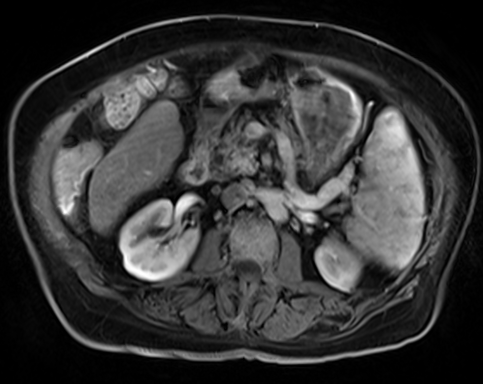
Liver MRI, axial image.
T1 fat-sat after contrast, arterial phase.
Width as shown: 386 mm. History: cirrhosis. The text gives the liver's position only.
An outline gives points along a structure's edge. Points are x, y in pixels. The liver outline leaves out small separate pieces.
The outline of the liver runs through 167,102 176,112 176,121 180,132 180,144 178,150 163,174 155,183 132,192 125,199 109,227 105,230 97,230 92,222 91,207 93,183 99,168 108,155 155,106.